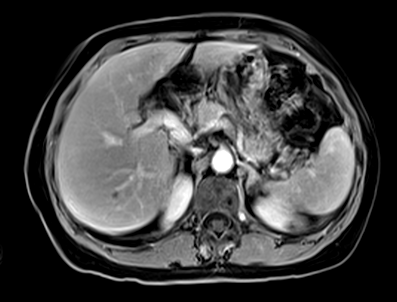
MRI of the liver, axial slice.
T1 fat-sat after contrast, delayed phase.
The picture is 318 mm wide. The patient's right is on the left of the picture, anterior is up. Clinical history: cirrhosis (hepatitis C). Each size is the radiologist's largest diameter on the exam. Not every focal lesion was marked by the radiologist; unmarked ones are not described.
{"findings": "There is a lesion of 14 mm in segment 6. It is darker than the liver in the delayed phase (washout). This slice passes off its center.",
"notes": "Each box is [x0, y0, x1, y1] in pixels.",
"position": "Bounding box of the lesion: [111, 191, 119, 200].", "impression": "With all sequences, the radiologist's category is LR-M (probably or definitely malignant, not specific for HCC). Biopsy showed moderately differentiated hepatocellular carcinoma."}